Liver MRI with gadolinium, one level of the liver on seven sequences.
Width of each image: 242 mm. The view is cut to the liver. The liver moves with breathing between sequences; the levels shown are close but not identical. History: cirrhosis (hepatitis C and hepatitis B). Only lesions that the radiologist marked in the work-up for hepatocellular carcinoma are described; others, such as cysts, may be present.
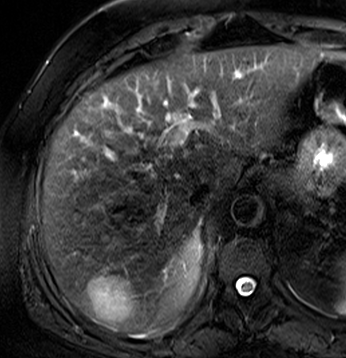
1. Fat-suppressed T2. An observation of 50 mm in segments 6 and 7 has high signal on T2.
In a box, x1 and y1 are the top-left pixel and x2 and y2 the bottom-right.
The observation in segments 6 and 7 lies within x1=89 y1=274 x2=135 y2=322.
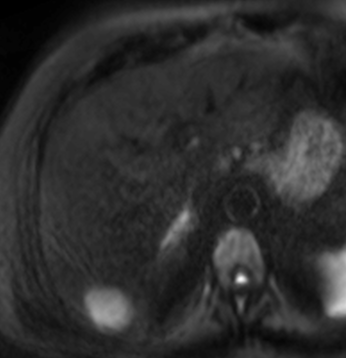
2. DWI at high b-value (b = 600 s/mm²). The observation in segments 6 and 7 is markedly hyperintense on high b-value diffusion. The observation in segments 6 and 7 lies within x1=87 y1=289 x2=131 y2=331.
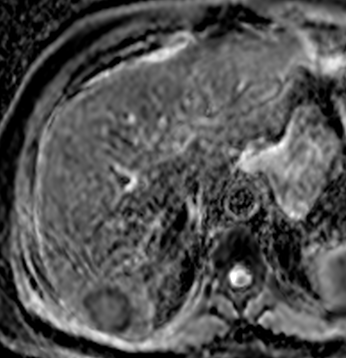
3. Apparent diffusion coefficient map. The observation in segments 6 and 7 can be seen on the ADC map. Bounding box of the observation in segments 6 and 7: x1=87 y1=289 x2=131 y2=332.
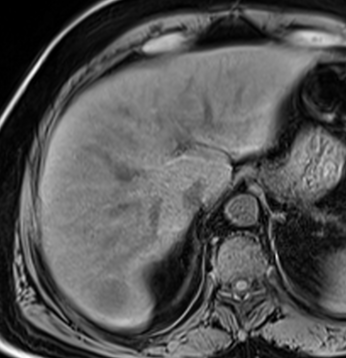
4. Fat-suppressed T1 before contrast. The observation in segments 6 and 7 is darker than the liver on pre-contrast T1. Bounding box of the observation in segments 6 and 7: x1=98 y1=281 x2=139 y2=321.
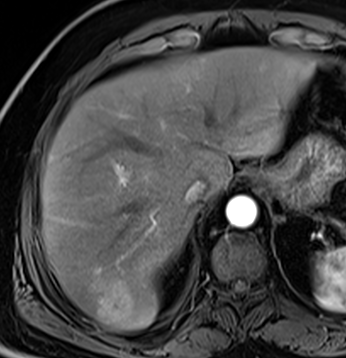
5. Arterial phase T1 with fat suppression. The observation in segments 6 and 7 shows arterial phase hyperenhancement. Position of the observation in segments 6 and 7: x1=96 y1=281 x2=132 y2=321.
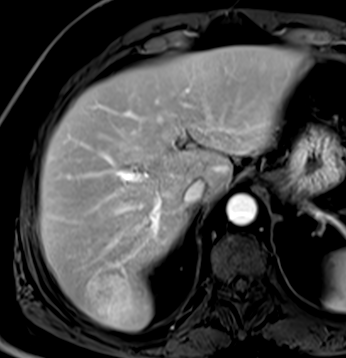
6. Fat-suppressed T1, portal venous phase. The observation in segments 6 and 7 stays brighter than the liver in the portal venous phase (no washout). Position of the observation in segments 6 and 7: x1=89 y1=277 x2=130 y2=317.
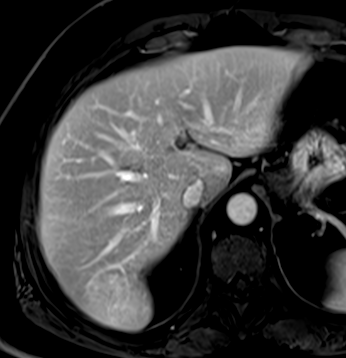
7. Delayed phase T1 with fat suppression. The observation in segments 6 and 7 does not wash out in the delayed phase. Bounding box of the observation in segments 6 and 7: x1=86 y1=279 x2=130 y2=321.
Description: The radiologist also recorded an enhancing capsule. It is cut away from its widest part on these views.
Impression: 50 mm observation in segments 6 and 7. Major features: arterial phase hyperenhancement and an enhancing capsule. Also recorded: necrosis. LR-5 (definitely HCC). Diagnosed as hepatocellular carcinoma on imaging. Also in view: a 14 mm segment 1 observation (LR-5, HCC by imaging).